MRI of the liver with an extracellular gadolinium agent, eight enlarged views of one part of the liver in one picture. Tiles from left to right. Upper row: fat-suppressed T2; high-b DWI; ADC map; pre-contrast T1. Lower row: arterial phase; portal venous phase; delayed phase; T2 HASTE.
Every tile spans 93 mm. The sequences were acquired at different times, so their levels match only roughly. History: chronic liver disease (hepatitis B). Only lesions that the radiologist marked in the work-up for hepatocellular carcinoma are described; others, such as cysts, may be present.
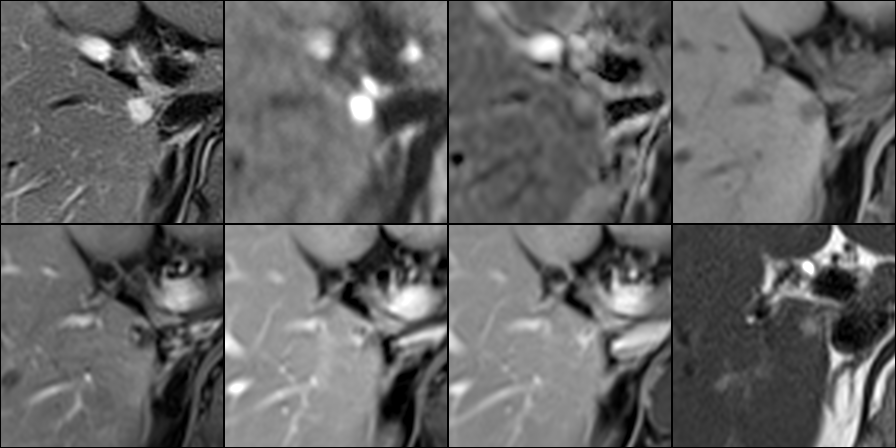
Findings: A lesion of 14 mm in segment V is seen. It is brighter than the liver on T2. It has low signal on pre-contrast T1. It is darker than the liver in the arterial phase. It is darker than the liver in the portal venous phase. It remains hyperintense to the liver in the delayed phase without washout and shows no capsule. It has no correlate on the ADC map.
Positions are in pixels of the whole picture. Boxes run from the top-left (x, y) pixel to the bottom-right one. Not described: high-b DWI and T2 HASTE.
On the delayed phase tile, the lesion lies within (577, 321) to (598, 345).
Conclusion: Lesion of 14 mm in segment V. LI-RADS LR-2. Final label: hemangioma.